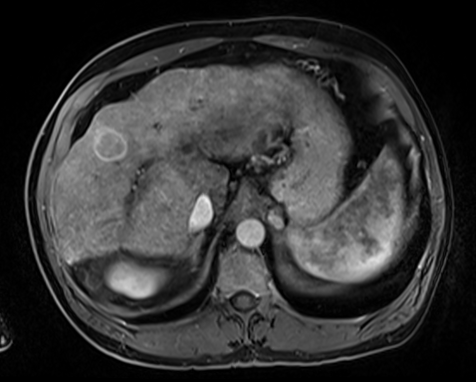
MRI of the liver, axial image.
T1 fat-sat after contrast, arterial phase.
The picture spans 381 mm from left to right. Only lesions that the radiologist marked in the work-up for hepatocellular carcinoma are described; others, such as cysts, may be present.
A 28 mm segment VIII nodule is seen. It is brighter than the liver in the arterial phase.
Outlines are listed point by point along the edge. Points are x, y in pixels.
The outline of the nodule runs through 105,126 118,133 126,143 125,153 123,156 115,159 104,159 100,158 95,153 94,143 96,135 99,130. On the whole exam it was read as LR-5, definitely HCC. HCC by imaging criteria.